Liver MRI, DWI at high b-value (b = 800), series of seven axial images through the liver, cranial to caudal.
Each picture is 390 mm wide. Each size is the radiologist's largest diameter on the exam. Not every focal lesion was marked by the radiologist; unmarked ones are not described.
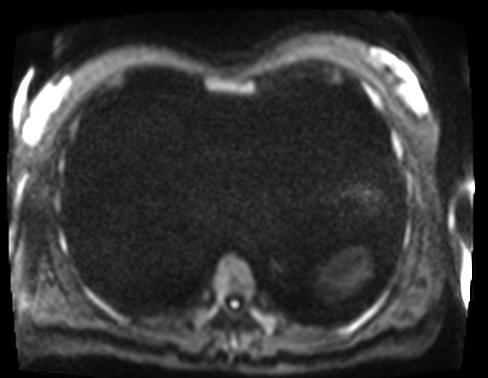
1.
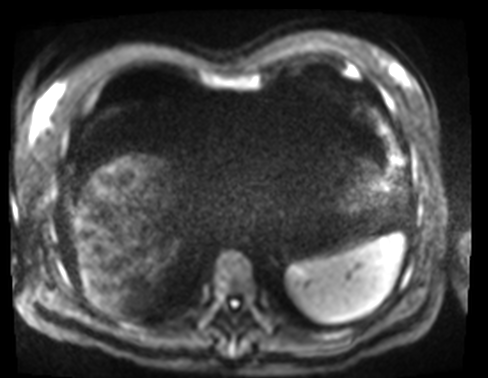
2.
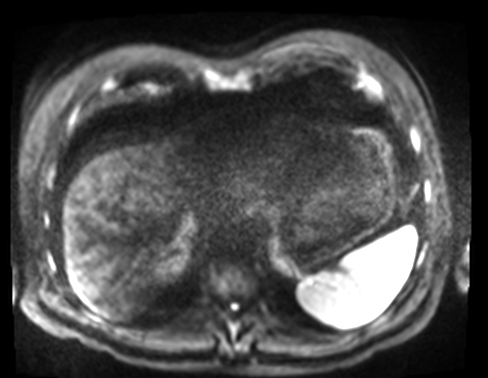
3.
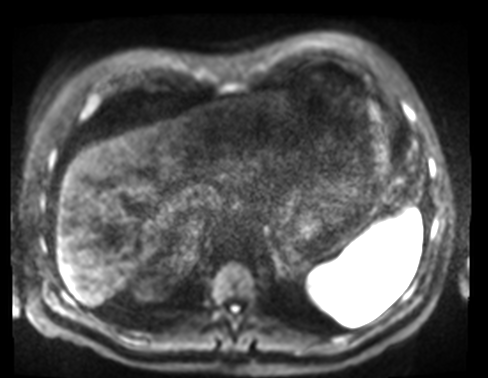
4.
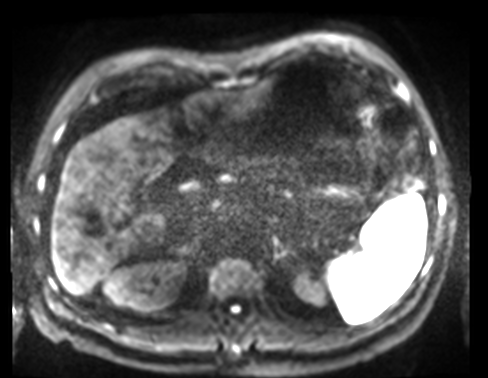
5.
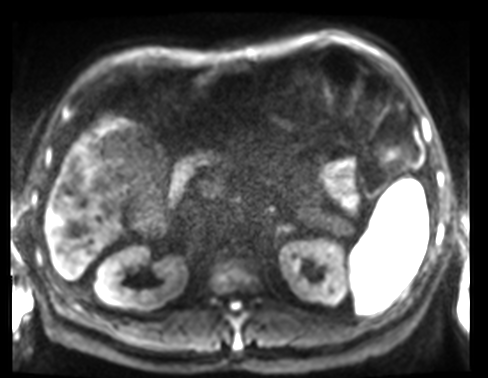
6.
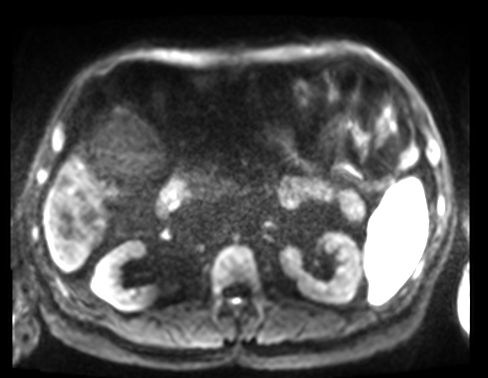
7.
- Impression: No HCC was found on this exam. Known cirrhosis.